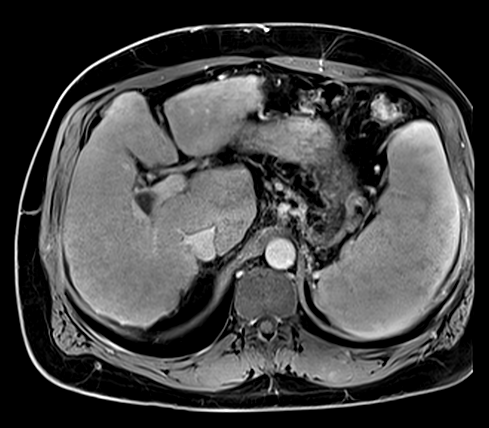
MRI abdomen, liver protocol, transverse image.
T1 fat-sat after contrast, portal venous phase.
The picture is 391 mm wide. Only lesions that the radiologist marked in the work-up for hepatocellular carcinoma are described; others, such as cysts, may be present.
No HCC was found on this exam. The liver is cirrhotic.